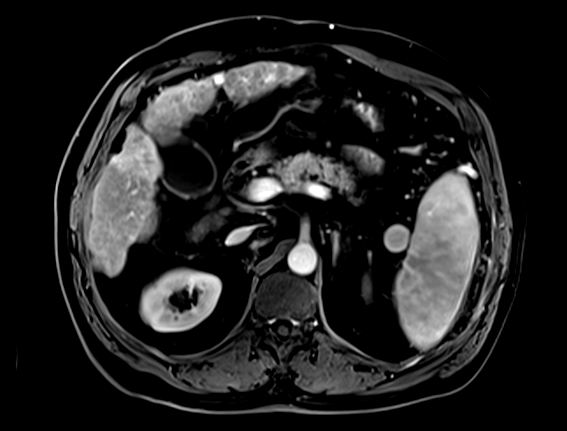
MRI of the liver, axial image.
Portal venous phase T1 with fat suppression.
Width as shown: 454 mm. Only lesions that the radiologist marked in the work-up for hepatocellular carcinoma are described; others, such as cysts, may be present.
Description: 48 mm segment 5 observation. It is brighter than the liver in the portal venous phase. An enhancing capsule in the portal venous phase was recorded for this lesion. Washout in the portal venous phase was recorded for this lesion but is not obvious on this image.
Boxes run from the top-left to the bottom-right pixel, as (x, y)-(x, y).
Bounding box of the observation: (112, 137)-(159, 179).
IMPRESSION: With all sequences, the radiologist's category is LI-RADS category LR-5 (definitely HCC). Tissue diagnosis: well differentiated HCC.